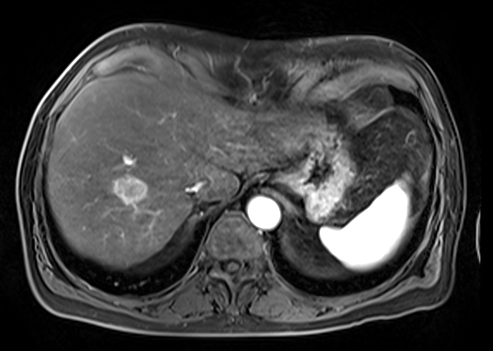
MRI of the liver, transverse image.
T1 fat-sat after contrast, arterial phase.
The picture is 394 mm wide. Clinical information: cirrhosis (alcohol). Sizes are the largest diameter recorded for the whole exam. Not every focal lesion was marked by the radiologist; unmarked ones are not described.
Reading: A lesion of 3.0 cm in segment VII is seen. It enhances more than the liver in the arterial phase.
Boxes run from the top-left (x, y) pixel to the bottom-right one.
The lesion lies within (115, 179) to (145, 200).
Impression: On the whole exam it was read as LR-5 (definitely HCC). Tissue diagnosis: poorly differentiated HCC.